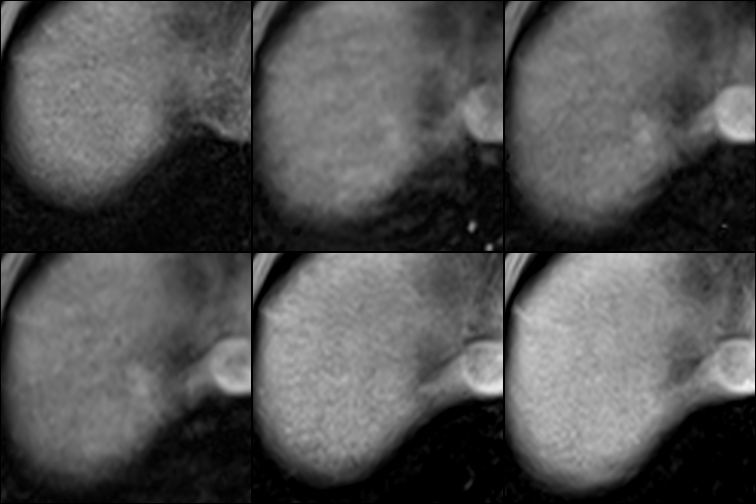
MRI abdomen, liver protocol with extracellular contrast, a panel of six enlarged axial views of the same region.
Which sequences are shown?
Tiles from left to right. Upper row: pre-contrast T1; arterial phase, first of three in one breath-hold; arterial phase, second of three in one breath-hold. Lower row: arterial phase, third of three in one breath-hold; portal venous phase; delayed phase.
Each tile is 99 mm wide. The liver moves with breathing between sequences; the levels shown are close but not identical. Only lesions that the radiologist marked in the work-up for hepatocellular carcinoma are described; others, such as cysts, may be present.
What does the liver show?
There is a 13 mm lesion in segment 8. It enhances more than the liver in the arterial phase. It has no correlate on pre-contrast T1, in the portal venous phase or in the delayed phase. It is small, is seen only after contrast and enhances in the arterial phase without washout, which fits nodule-like arterial phase hyperenhancement (NAPH).
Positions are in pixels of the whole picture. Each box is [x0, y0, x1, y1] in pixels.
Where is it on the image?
On the third arterial phase tile, the lesion lies within [129, 368, 149, 394].
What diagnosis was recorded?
Lesion of 13 mm in segment 8. LR-3, intermediate probability of malignancy. The radiologist's working diagnosis was a dysplastic nodule.